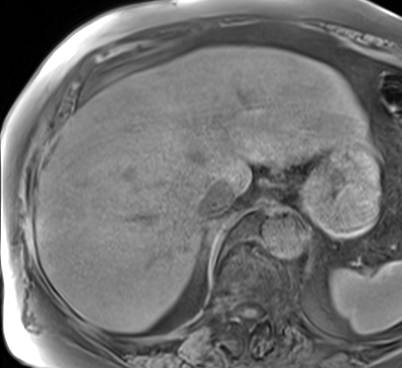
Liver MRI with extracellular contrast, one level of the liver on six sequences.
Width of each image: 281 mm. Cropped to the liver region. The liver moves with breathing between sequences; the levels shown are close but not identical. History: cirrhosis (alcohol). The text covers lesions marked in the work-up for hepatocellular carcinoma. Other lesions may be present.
(1/6) Unenhanced T1 fat-sat. A 12 mm segment VI lesion can be seen on pre-contrast T1.
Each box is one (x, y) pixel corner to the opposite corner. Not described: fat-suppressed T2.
The lesion in segment VI lies within (184, 243) to (190, 251).
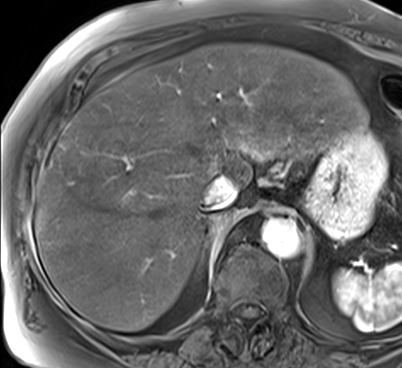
(2/6) T1 fat-sat after contrast, arterial phase. The lesion in segment VI has nearly the same signal as the liver in the arterial phase. Bounding box of the lesion in segment VI: (184, 238) to (193, 246).
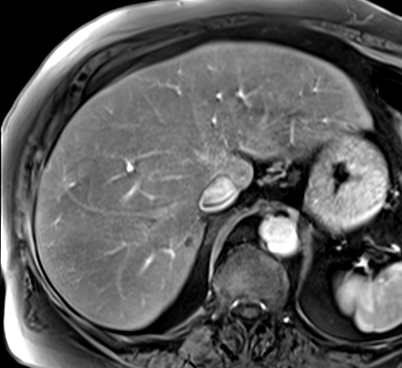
(3/6) Fat-suppressed T1, portal venous phase. The lesion in segment VI shows washout in the portal venous phase and is bordered by an enhancing capsule. Bounding box of the lesion in segment VI: (182, 235) to (193, 247).
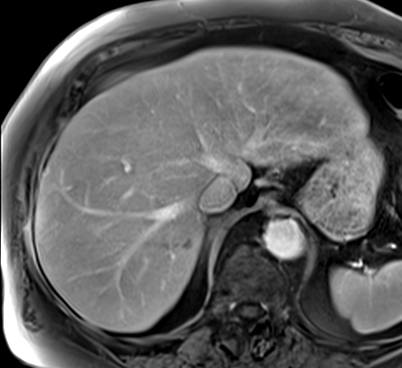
(4/6) Fat-suppressed T1, delayed phase. The lesion in segment VI washes out in the delayed phase. Bounding box of the lesion in segment VI: (182, 238) to (192, 249).
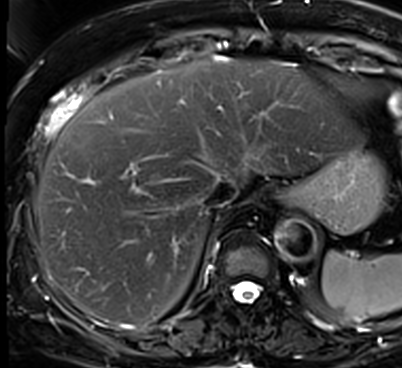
(5/6) T2 fat-sat.
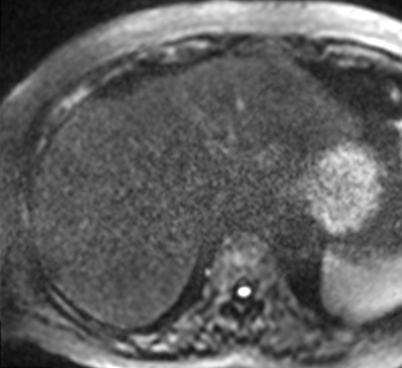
(6/6) Diffusion-weighted, high b-value (b = 800 s/mm²). The lesion in segment VI cannot be told from the liver on high b-value diffusion.
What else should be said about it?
Arterial phase hyperenhancement was recorded for this lesion but is not obvious on these images.
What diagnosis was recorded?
12 mm lesion in segment VI. Major LI-RADS features recorded: arterial phase hyperenhancement, washout and an enhancing capsule. Also recorded: fat in the lesion. LR-5, definitely HCC. Diagnosed as hepatocellular carcinoma on imaging. Also in view: a 13 mm segment VIII lesion (LR-5, HCC by imaging).